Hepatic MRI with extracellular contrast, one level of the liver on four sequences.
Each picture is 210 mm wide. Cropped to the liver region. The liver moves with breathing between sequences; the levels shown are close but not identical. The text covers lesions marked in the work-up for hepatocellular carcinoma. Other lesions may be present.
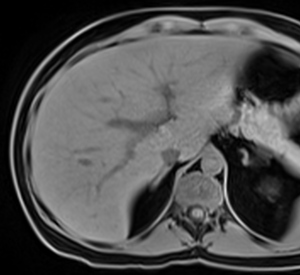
(1/4) Fat-suppressed T1 before contrast.
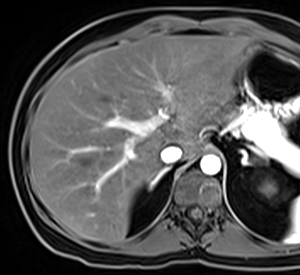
(2/4) Fat-suppressed T1, arterial phase.
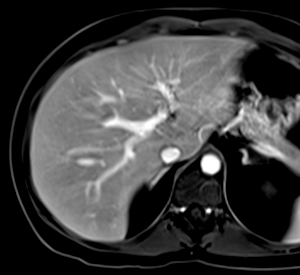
(3/4) Portal venous phase T1 with fat suppression.
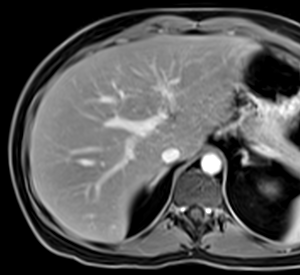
(4/4) Fat-suppressed T1, delayed phase.
No hepatocellular carcinoma was diagnosed in this patient. Chronic liver disease without cirrhosis.